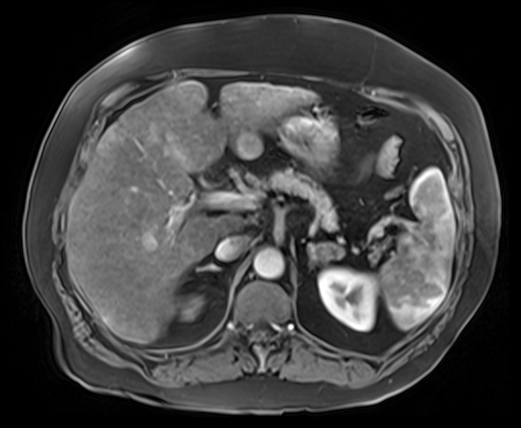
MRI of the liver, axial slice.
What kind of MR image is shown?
Fat-suppressed T1, arterial phase.
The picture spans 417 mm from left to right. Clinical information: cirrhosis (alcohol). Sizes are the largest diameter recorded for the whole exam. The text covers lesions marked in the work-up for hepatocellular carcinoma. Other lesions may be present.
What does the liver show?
This image shows a nodule of 17 mm in segment VI. It is hyperenhancing in the arterial phase. 25 mm segment III nodule. It is brighter than the liver in the arterial phase.
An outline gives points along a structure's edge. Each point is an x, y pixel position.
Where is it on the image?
Outline of the nodule in segment VI: 147,232 156,239 156,248 152,251 146,249 143,244 143,237. The outline of the nodule in segment III runs through 247,133 259,137 263,145 261,155 255,159 247,159 243,157 237,149 238,139.